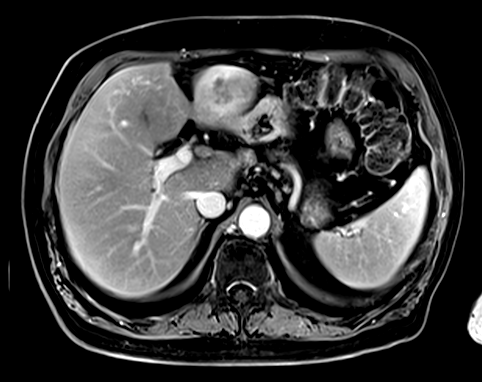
MRI abdomen, liver protocol, transverse image.
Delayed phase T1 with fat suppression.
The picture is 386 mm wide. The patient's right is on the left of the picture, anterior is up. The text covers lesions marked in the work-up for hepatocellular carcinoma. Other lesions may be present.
A 62 mm observation in segments 2 and 3 is seen. It is about isointense to the liver in the delayed phase and is bordered by an enhancing capsule. The radiologist also recorded washout in the delayed phase, which is at most subtle on this image.
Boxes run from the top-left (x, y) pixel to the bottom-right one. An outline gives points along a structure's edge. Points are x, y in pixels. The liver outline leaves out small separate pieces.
Position of the observation: (199, 72) to (266, 113). On the whole exam it was read as LI-RADS LR-5. Diagnosed as hepatocellular carcinoma on imaging.
Liver outline: 133,63 175,64 181,76 181,95 186,104 188,102 185,98 185,85 188,80 210,66 222,64 243,66 259,79 265,90 263,106 241,131 220,131 212,126 196,123 193,120 188,129 162,147 162,150 171,149 174,146 229,147 243,158 243,171 227,198 215,213 207,231 196,246 177,281 160,295 120,295 108,292 97,282 80,254 66,237 58,216 57,161 66,126 74,111 113,71.